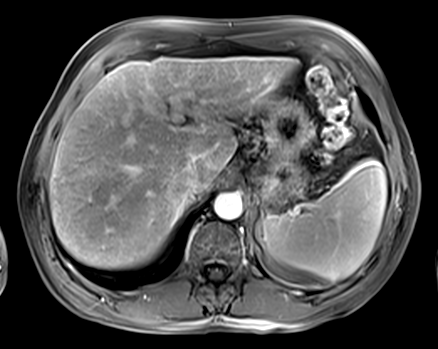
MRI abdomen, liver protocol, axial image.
Delayed phase T1 with fat suppression.
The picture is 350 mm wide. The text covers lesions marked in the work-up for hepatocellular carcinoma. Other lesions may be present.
{"findings": "This image shows a 32 mm segment 7 observation. It has nearly the same signal as the liver in the delayed phase and has an enhancing capsule. It is cut away from its widest part here. The radiologist also recorded washout in the delayed phase, which is at most subtle on this image.",
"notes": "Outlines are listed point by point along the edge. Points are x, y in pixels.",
"position": "The outline of the observation runs through 181,173 188,173 194,179 187,188 187,192 184,194 177,194 174,188 174,182.", "impression": "Reading of the full exam: LI-RADS category LR-5 (definitely HCC). Tissue diagnosis: moderately differentiated HCC."}